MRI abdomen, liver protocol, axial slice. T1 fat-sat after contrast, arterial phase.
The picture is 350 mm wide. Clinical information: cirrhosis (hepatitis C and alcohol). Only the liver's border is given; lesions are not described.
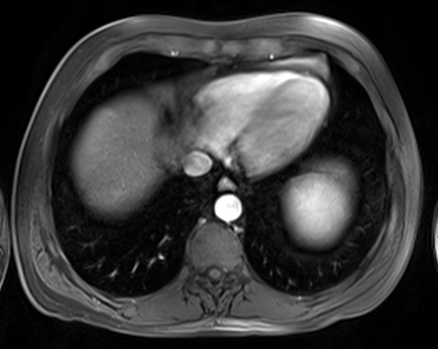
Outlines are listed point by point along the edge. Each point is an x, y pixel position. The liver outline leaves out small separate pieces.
The liver's border passes through (212, 69) (210, 76) (193, 92) (195, 104) (199, 110) (199, 122) (187, 145) (177, 156) (175, 165) (169, 163) (163, 167) (165, 175) (158, 184) (145, 195) (133, 212) (125, 215) (114, 215) (98, 209) (82, 192) (79, 180) (79, 168) (77, 166) (77, 155) (79, 153) (82, 136) (97, 111) (112, 101) (129, 96) (144, 94) (163, 85) (175, 84) (177, 82) (193, 79) (199, 75) (209, 72).